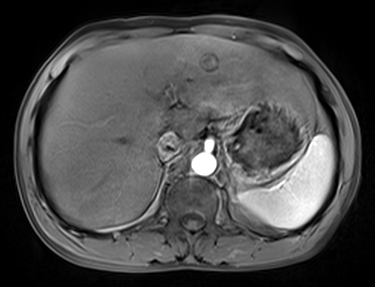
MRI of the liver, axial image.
Fat-suppressed T1, arterial phase.
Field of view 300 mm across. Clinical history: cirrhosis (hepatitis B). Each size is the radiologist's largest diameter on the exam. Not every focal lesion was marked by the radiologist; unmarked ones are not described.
- Findings: A 1.8 cm segment 2 lesion is seen. It is about isointense to the liver in the arterial phase. Arterial phase hyperenhancement was recorded for this lesion but is not obvious on this image.
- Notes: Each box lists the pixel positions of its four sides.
- Position: Position of the lesion: left=200, top=53, right=218, bottom=71.